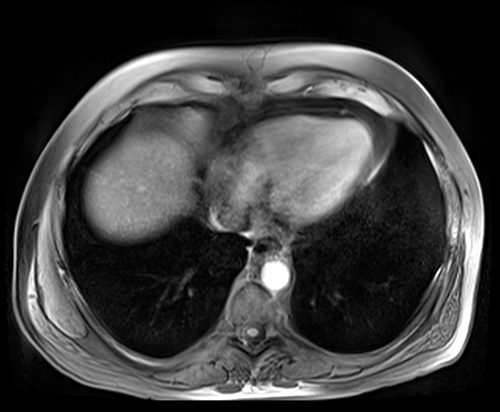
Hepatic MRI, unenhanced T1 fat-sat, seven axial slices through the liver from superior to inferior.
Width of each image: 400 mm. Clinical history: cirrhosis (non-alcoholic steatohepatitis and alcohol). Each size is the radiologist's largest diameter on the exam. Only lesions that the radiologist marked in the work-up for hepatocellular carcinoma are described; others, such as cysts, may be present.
Image 1
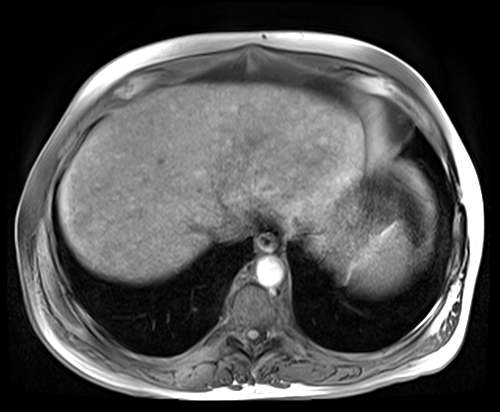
Image 2
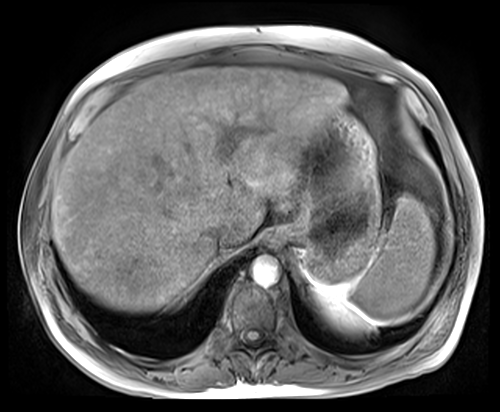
Image 3: A lesion of 1.7 cm in segment VIII is mildly hyperintense on pre-contrast T1.
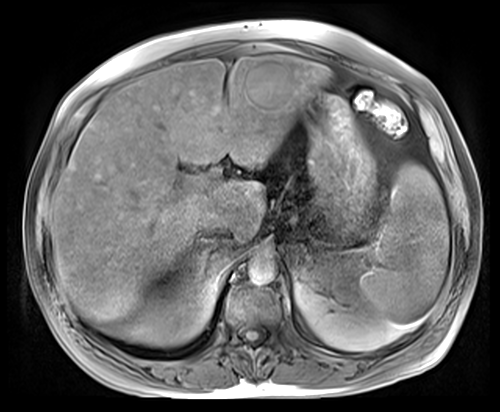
Image 4: A 4.2 cm lesion in segment III has nearly the same signal as the liver on pre-contrast T1.
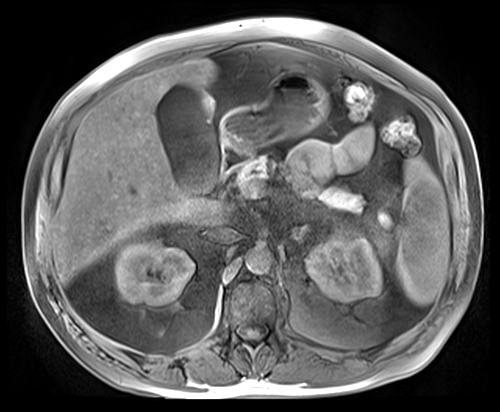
Image 5
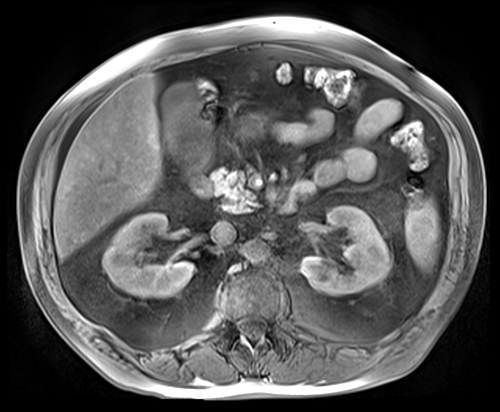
Image 6
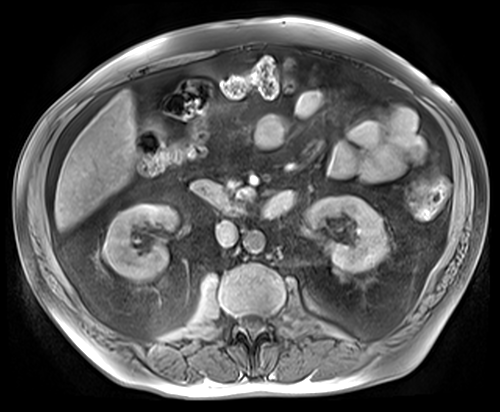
Image 7
Findings: The lesion of 2.8 cm in segment II has no correlate on pre-contrast T1.
Summary: Marked on the whole exam (three): 1.7 cm lesion in segment VIII, LR-3, presumed dysplastic nodule; lesion of 4.2 cm in segment III, LR-5, HCC by imaging; 2.8 cm lesion in segment II, LR-5, HCC by imaging. Recorded pattern: multiple tumors; Barcelona criteria: beyond early stage. Background liver as recorded for the exam: mild cirrhotic distortion.